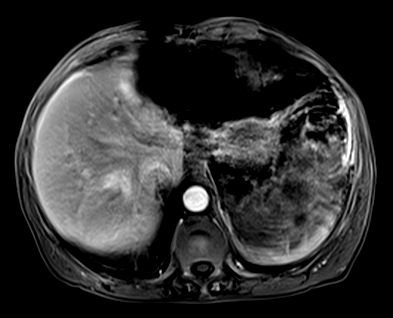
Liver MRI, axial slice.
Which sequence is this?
Portal venous phase T1 with fat suppression.
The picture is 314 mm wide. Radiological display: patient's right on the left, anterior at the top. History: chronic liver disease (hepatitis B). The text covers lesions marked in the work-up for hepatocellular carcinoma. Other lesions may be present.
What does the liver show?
No HCC was found on this exam.